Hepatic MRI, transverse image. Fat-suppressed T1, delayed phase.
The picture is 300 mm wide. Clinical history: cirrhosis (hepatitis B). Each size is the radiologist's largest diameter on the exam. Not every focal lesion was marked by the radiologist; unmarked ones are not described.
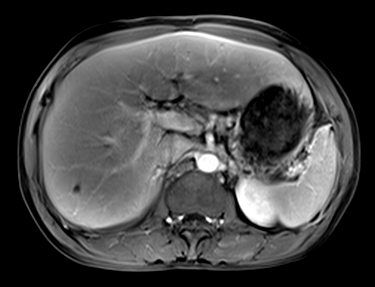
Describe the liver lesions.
14 mm segment V observation. It shows subtle washout in the delayed phase. This slice passes off its center.
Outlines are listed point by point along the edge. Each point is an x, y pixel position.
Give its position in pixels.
Outline of the observation: 118,118 120,118 125,123 123,126 116,125 116,120.
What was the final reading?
On the whole exam it was read as LR-5, definitely HCC. HCC by imaging criteria.